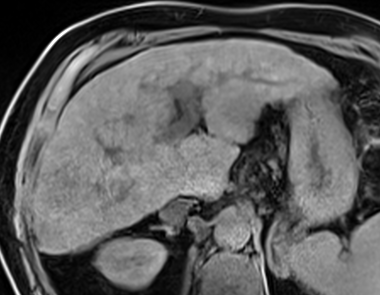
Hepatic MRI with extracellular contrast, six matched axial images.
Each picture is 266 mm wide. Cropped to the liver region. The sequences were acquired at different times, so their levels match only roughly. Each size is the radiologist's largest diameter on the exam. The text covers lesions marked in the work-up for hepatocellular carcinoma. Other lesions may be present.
Image 1 of 6: Pre-contrast T1 with fat suppression. The observation of 6.3 cm in segments V, VI, VII and VIII cannot be told from the liver on pre-contrast T1.
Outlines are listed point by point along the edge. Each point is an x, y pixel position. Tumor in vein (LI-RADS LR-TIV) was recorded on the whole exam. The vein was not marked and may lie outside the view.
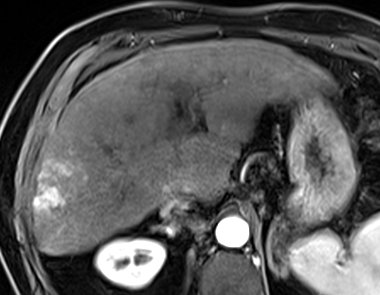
Image 2 of 6: Arterial phase T1 with fat suppression. The observation shows arterial phase hyperenhancement. The outline of the observation runs through 70,147 78,152 85,169 86,186 90,191 88,198 66,203 57,210 47,212 33,210 35,189 40,172 50,159 59,158.
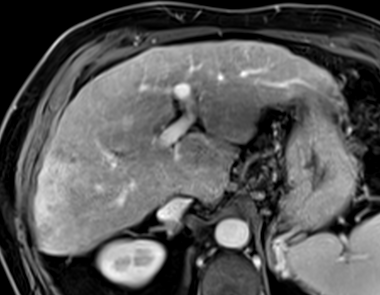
Image 3 of 6: Portal venous phase T1 with fat suppression. The observation remains hyperintense to the liver in the portal venous phase without washout and shows no capsule. Outline of the observation: 47,160 64,165 82,165 86,169 86,184 89,188 78,193 69,205 56,210 44,222 37,224 35,203 38,181.
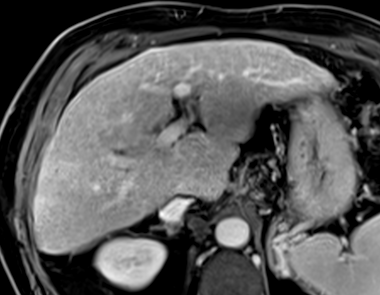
Image 4 of 6: T1 fat-sat after contrast, delayed phase. The observation does not wash out in the delayed phase. Outline of the observation: 50,152 74,152 81,159 80,182 78,186 64,198 40,198 37,195 42,181 42,170 45,167.
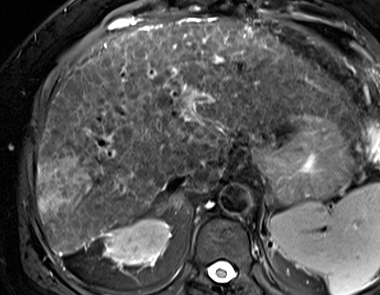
Image 5 of 6: T2 fat-sat. The observation is hyperintense on T2. The outline of the observation runs through 61,154 74,154 80,158 92,180 91,191 82,204 65,205 54,218 45,219 41,214 36,189 37,174 46,159.
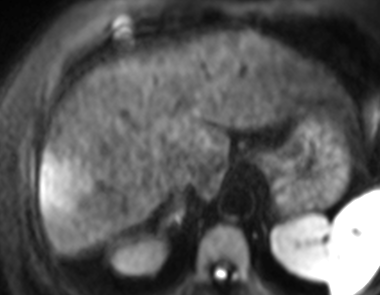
Image 6 of 6: Diffusion-weighted, high b-value, b600. The observation is hyperintense on high b-value diffusion. Outline of the observation: 48,154 62,162 73,162 93,182 89,192 78,198 78,207 74,211 42,205 40,176.
Impression: 6.3 cm observation in segments V, VI, VII and VIII. Also recorded: mosaic architecture. Biopsy: hepatocellular carcinoma.